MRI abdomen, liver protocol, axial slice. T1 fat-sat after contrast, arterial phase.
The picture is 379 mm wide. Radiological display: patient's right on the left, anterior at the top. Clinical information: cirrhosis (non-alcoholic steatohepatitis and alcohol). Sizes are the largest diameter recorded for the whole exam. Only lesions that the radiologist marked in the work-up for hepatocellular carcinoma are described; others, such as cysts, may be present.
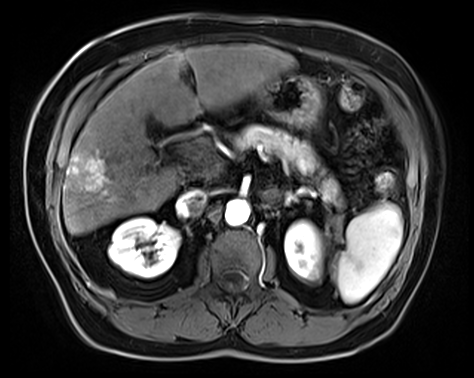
- Findings: This image shows an observation of 63 mm in segments 5, 6, 7 and 8. It enhances more than the liver in the arterial phase.
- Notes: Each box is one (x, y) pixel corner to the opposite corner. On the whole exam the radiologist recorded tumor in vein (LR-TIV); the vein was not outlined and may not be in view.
- Position: Bounding box of the observation: (65, 151) to (114, 202).
- Impression: Tissue diagnosis: HCC.